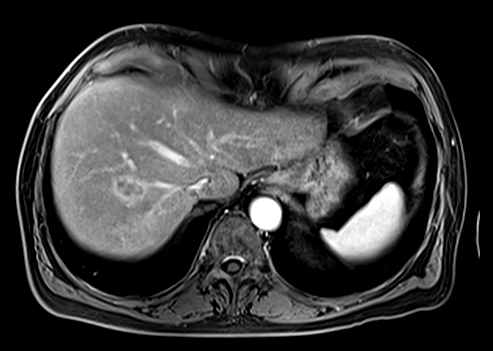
Liver MRI, axial slice.
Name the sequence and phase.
Fat-suppressed T1, delayed phase.
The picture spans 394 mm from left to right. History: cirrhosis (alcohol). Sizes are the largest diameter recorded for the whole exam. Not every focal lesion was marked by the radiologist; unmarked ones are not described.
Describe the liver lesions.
There is a 30 mm segment 7 observation. It is about isointense to the liver in the delayed phase and has an enhancing capsule. The radiologist also recorded washout in the delayed phase, which is at most subtle on this image.
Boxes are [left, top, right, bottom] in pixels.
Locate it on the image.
Position of the observation: [116, 180, 148, 203].
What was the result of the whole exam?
Reading of the full exam: LI-RADS LR-5. Tissue diagnosis: poorly differentiated HCC.